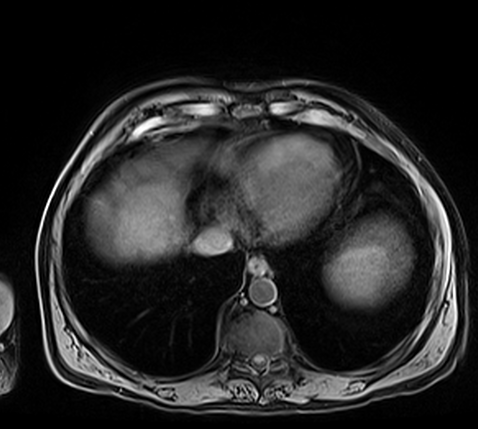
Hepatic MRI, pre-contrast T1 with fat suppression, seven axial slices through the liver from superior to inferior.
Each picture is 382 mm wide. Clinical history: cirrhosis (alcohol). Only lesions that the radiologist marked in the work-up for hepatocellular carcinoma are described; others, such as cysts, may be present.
1.
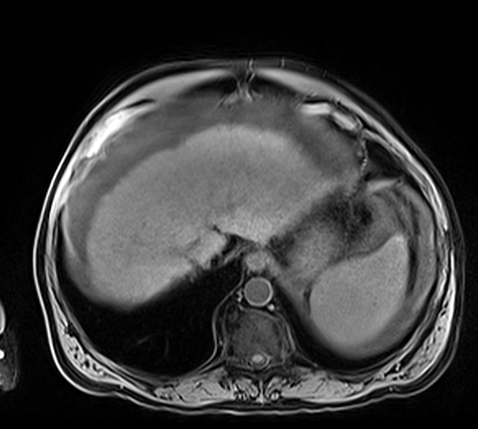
2.
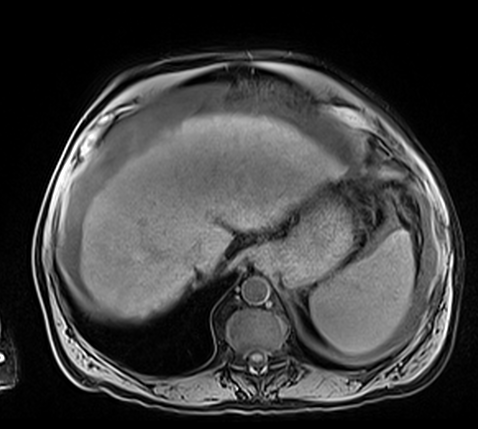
3. A 15 mm segment 7 nodule is mildly hyperintense on pre-contrast T1.
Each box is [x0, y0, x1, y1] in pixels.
Position of the nodule: [133, 247, 150, 263].
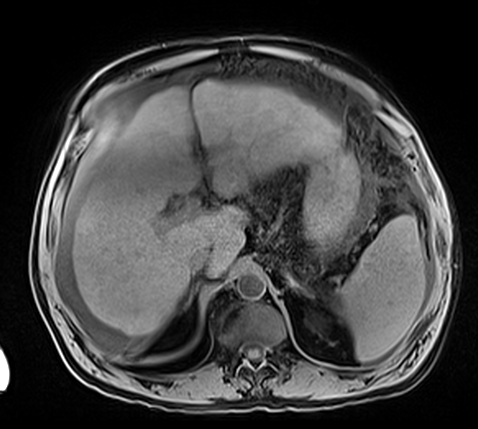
4.
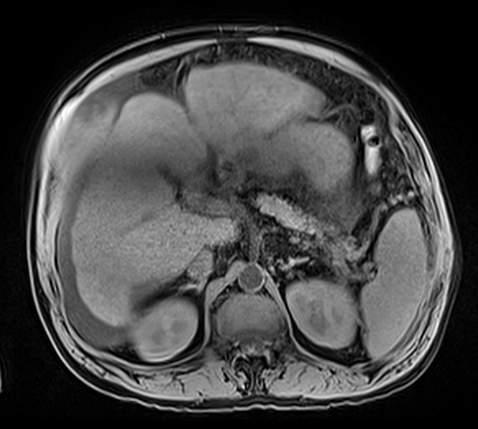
5.
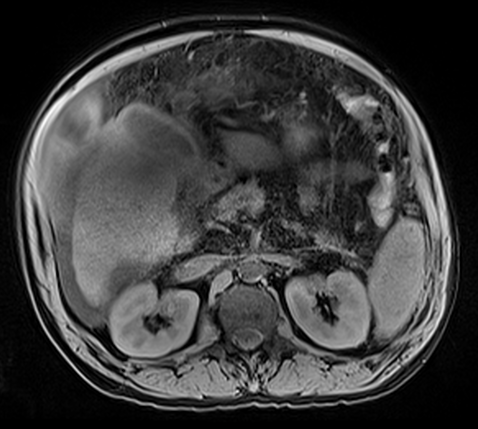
6.
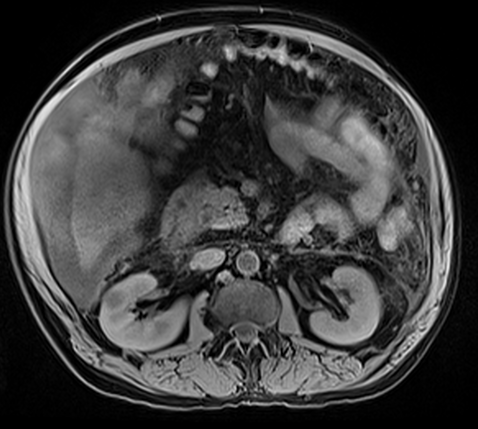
7.
IMPRESSION: Marked on the whole exam (one): 15 mm nodule in segment 7, LR-5, biopsy-proven HCC. Recorded pattern: single tumor; Barcelona criteria: very early stage. The radiologist recorded moderate cirrhotic distortion.